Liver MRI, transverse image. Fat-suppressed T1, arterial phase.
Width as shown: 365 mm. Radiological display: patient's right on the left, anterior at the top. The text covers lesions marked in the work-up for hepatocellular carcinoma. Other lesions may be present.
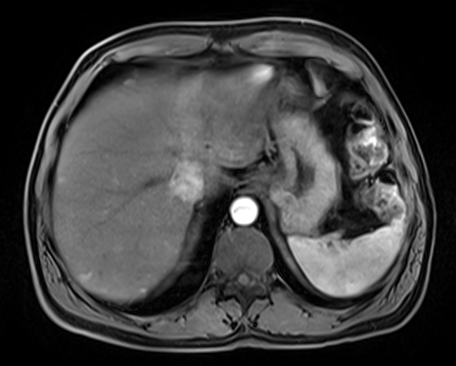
IMPRESSION: No hepatocellular carcinoma was diagnosed in this patient. No cirrhosis was recorded.
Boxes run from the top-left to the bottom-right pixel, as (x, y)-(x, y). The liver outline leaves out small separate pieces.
The liver lies within (55, 75)-(272, 297).